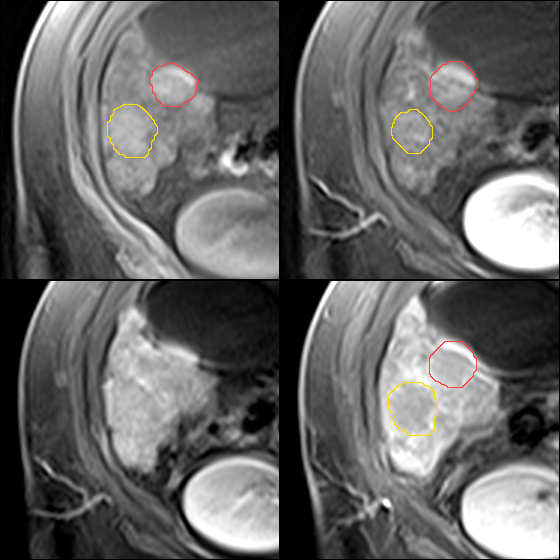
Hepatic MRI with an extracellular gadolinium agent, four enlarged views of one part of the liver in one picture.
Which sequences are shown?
Top row, left to right: pre-contrast T1; arterial phase. Bottom row: portal venous phase; delayed phase.
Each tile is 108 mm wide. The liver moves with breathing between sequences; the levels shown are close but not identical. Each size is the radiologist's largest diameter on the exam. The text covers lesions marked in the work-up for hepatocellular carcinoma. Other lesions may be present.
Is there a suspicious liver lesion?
A lesion of 18 mm in segment 6 is seen. It has high signal on pre-contrast T1. It is brighter than the liver in the arterial phase. It shows subtle washout in the delayed phase. It is not visible in the portal venous phase.
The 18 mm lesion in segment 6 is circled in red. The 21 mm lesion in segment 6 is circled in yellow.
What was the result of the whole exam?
18 mm segment 6 lesion. Major features: arterial phase hyperenhancement and washout. LI-RADS LR-5. HCC by imaging criteria. Another marked finding is a lesion of 21 mm in segment 6 (LR-5, HCC by imaging).